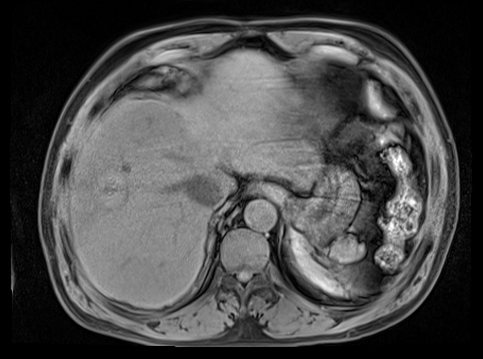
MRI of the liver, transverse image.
Unenhanced T1 fat-sat.
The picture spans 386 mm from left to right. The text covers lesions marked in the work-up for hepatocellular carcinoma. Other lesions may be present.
FINDINGS: There is a lesion of 21 mm in segment 8. It is about isointense to the liver on pre-contrast T1. A 37 mm lesion in segment 8 is seen. It is about isointense to the liver on pre-contrast T1.
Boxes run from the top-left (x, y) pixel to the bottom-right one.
The 21 mm lesion in segment 8 lies within (71, 195) to (92, 211). Position of the 37 mm lesion in segment 8: (98, 171) to (124, 209).